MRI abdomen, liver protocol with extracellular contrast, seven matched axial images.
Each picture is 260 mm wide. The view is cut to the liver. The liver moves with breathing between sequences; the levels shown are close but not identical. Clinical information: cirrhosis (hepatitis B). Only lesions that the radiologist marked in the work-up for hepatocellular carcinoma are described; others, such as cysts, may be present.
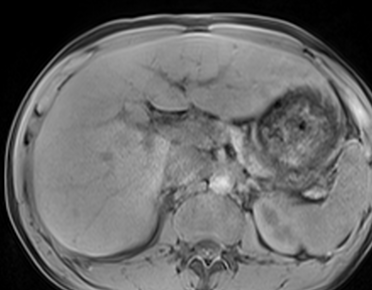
1. Unenhanced T1 fat-sat. A 14 mm lesion in segment 5 is about isointense to the liver on pre-contrast T1.
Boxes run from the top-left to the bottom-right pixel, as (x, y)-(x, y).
The lesion in segment 5 lies within (116, 133)-(127, 144).
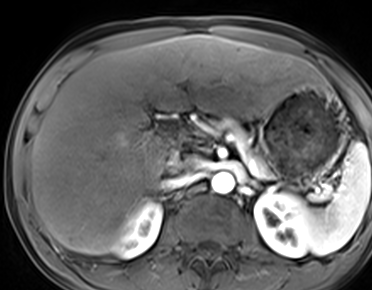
2. Fat-suppressed T1, arterial phase. The lesion in segment 5 enhances more than the liver in the arterial phase. The lesion in segment 5 lies within (115, 131)-(126, 145).
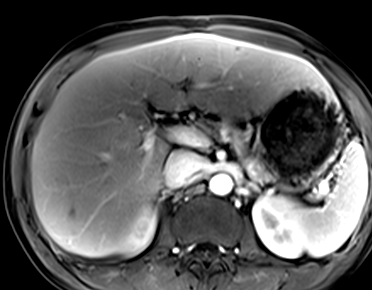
3. T1 fat-sat after contrast, portal venous phase. The lesion in segment 5 is partly darker than the liver in the portal venous phase (subtle washout). Position of the lesion in segment 5: (115, 133)-(126, 145).
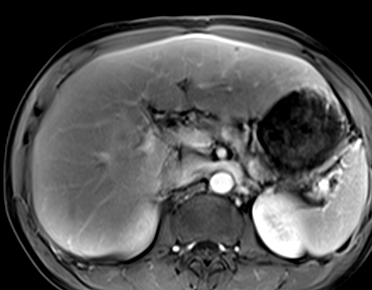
4. Fat-suppressed T1, delayed phase. The lesion in segment 5 shows washout in the delayed phase. The lesion in segment 5 lies within (117, 131)-(126, 140).
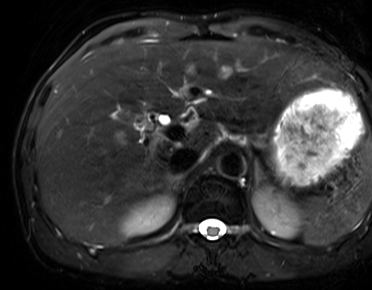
5. T2 with fat suppression. The lesion in segment 5 is hyperintense on T2. Position of the lesion in segment 5: (115, 129)-(126, 142).
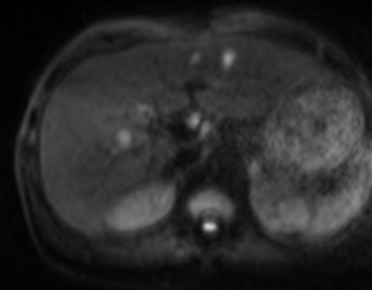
6. Diffusion-weighted, high b-value (b = 600). The lesion in segment 5 is hyperintense on high b-value diffusion. Bounding box of the lesion in segment 5: (117, 130)-(129, 145).
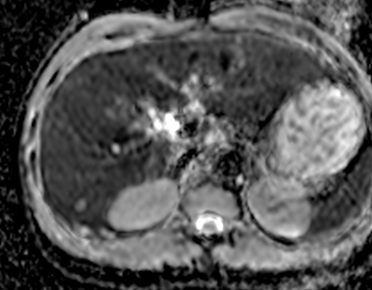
7. ADC map. The lesion in segment 5 can be seen on the ADC map. The lesion in segment 5 lies within (114, 128)-(129, 141).
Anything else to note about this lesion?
It is cut away from its widest part on these views.
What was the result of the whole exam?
Lesion of 14 mm in segment 5. Major LI-RADS features recorded: arterial phase hyperenhancement and washout. LR-5 (definitely HCC). HCC by imaging criteria. A further 18 mm segment 2 lesion is also in view (LR-5, HCC by imaging). Also in view: a 12 mm segment 2 lesion (LR-5, HCC by imaging).